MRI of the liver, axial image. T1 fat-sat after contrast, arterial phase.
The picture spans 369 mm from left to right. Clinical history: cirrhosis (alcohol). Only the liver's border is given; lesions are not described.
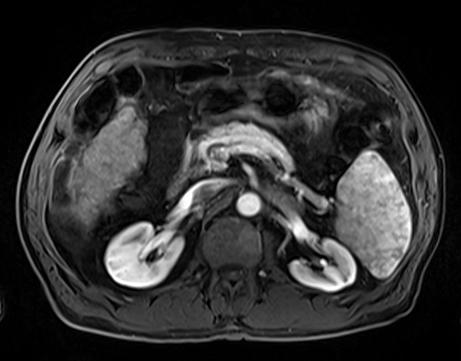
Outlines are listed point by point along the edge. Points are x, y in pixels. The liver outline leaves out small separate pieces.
The liver's border passes through 124,109 132,109 133,118 143,123 140,138 145,157 138,163 136,168 126,176 125,182 101,205 96,218 93,221 88,222 77,218 73,209 72,185 76,173 82,164 85,153 99,133. Another part of it: 277,71 289,76 306,76 311,78 320,86 336,91 347,99 339,99 333,94 325,93 317,87 298,82 291,77 280,78 272,74.